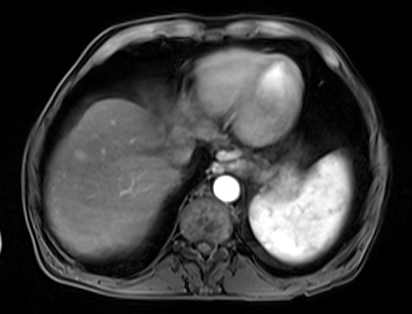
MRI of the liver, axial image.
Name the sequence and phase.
Arterial phase T1 with fat suppression.
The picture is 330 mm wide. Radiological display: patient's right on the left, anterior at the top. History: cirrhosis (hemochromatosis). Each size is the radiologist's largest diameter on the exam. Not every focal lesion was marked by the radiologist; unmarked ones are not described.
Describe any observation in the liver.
This image shows a 12 mm segment VII lesion. It shows arterial phase hyperenhancement. It is cut away from its widest part here.
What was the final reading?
On the whole exam it was read as LI-RADS LR-4. The radiologist's working diagnosis was a dysplastic nodule.